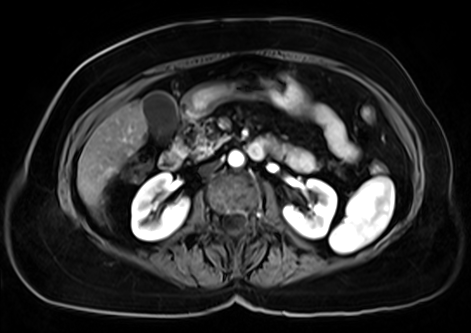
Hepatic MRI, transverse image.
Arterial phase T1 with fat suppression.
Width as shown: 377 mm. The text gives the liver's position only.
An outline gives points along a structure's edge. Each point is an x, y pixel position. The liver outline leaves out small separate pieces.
Liver outline: (136, 101) (139, 101) (140, 108) (146, 122) (146, 139) (121, 163) (105, 186) (96, 195) (94, 202) (89, 203) (83, 197) (78, 183) (79, 167) (85, 154) (85, 150) (94, 138) (95, 134) (117, 112).